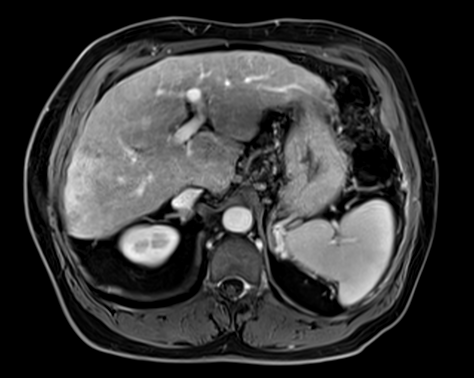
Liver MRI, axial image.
Fat-suppressed T1, portal venous phase.
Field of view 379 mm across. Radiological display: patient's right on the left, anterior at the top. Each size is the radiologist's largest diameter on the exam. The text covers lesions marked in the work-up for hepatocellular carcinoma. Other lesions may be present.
Findings: 63 mm lesion in segments 5, 6, 7 and 8. It stays brighter than the liver in the portal venous phase (no washout) and shows no capsule.
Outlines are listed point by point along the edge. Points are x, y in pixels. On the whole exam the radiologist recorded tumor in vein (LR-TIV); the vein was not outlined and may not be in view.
Outline of the lesion: (75, 156) (90, 160) (107, 160) (110, 163) (112, 180) (102, 184) (94, 195) (83, 199) (73, 209) (67, 211) (65, 193) (68, 187) (68, 173).
Conclusion: Tissue diagnosis: HCC.